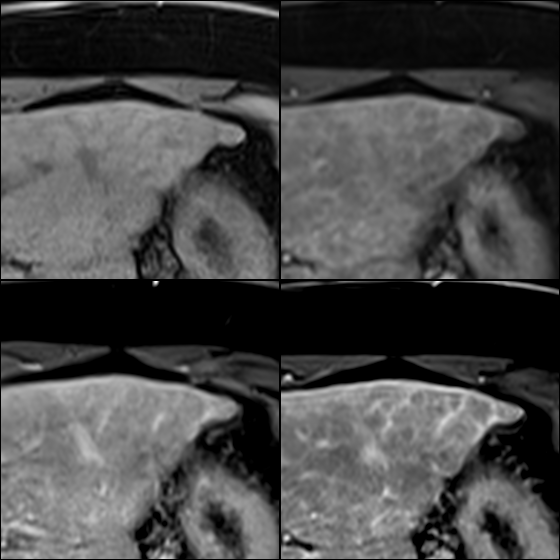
Hepatic MRI with an extracellular gadolinium agent, four enlarged views of one part of the liver in one picture.
Top row, left to right: pre-contrast T1; early post-contrast T1. Bottom row: portal venous phase; delayed phase.
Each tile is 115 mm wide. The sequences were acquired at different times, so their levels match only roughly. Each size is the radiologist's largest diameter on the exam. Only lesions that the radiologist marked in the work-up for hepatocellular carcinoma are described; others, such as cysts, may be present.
Conclusion: No hepatocellular carcinoma was diagnosed in this patient. Background: cirrhosis.